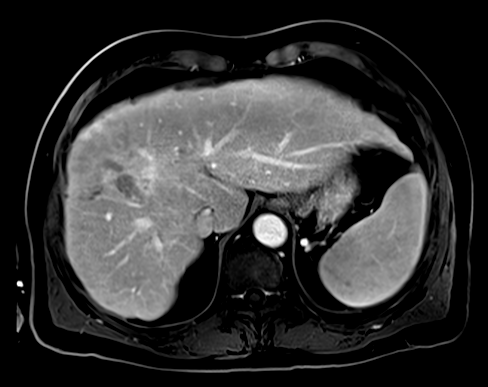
MRI abdomen, liver protocol, transverse image.
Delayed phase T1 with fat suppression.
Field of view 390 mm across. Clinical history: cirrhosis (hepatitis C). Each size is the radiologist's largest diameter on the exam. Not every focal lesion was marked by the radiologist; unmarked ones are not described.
70 mm mass in segment 8. It washes out in the delayed phase and is bordered by an enhancing capsule. This slice passes off its center.
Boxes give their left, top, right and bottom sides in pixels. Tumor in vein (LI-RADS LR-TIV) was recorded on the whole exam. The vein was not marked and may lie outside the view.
Position of the mass: left=102, top=150, right=155, bottom=205. Recorded diagnosis: HCC.